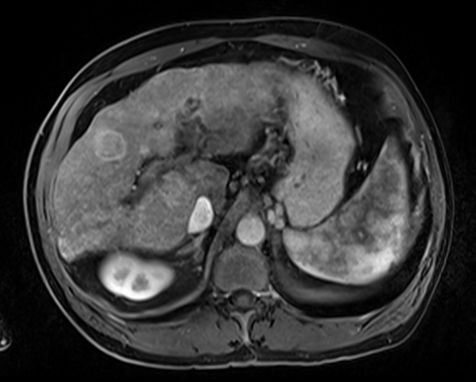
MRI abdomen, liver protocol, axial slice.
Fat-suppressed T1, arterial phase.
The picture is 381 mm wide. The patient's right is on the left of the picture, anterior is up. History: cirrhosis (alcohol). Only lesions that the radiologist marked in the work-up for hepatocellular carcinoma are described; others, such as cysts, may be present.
{"findings": "2.8 cm nodule in segment 8. It is brighter than the liver in the arterial phase.",
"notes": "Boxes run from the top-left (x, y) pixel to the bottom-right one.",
"position": "The nodule lies within (95, 130) to (125, 159). A second reader placed it within (95, 130) to (124, 159).", "impression": "Reading of the full exam: LR-5 (definitely HCC). Diagnosed as hepatocellular carcinoma on imaging."}